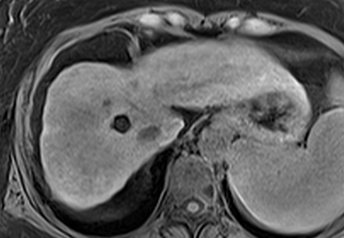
MRI of the liver with an extracellular gadolinium agent, seven matched axial images.
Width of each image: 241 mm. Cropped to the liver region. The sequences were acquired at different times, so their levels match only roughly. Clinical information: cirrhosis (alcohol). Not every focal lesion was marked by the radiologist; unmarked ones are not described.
(1/7) Fat-suppressed T1 before contrast. The 11 mm nodule in segment 8 has no correlate on pre-contrast T1.
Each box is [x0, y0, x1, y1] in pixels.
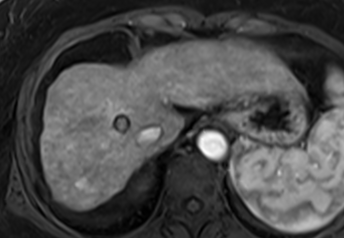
(2/7) Fat-suppressed T1, arterial phase. The nodule shows arterial phase hyperenhancement. Bounding box of the nodule: [75, 177, 85, 188].
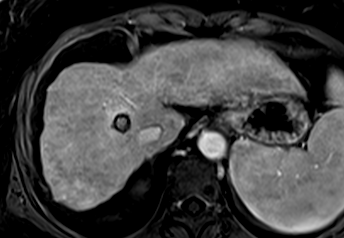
(3/7) T1 fat-sat after contrast, portal venous phase. The nodule remains hyperintense to the liver in the portal venous phase without washout and has no enhancing capsule. The nodule lies within [75, 181, 84, 187].
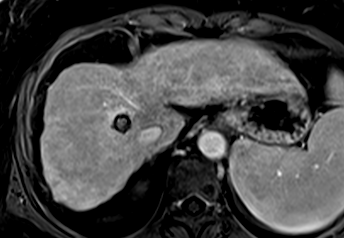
(4/7) Delayed phase T1 with fat suppression. The nodule shows no washout in the delayed phase. Position of the nodule: [78, 178, 86, 188].
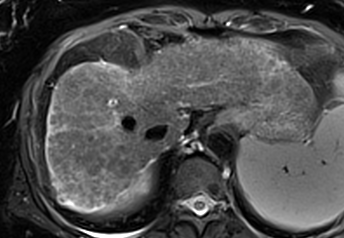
(5/7) T2 fat-sat. The nodule has no correlate on T2.
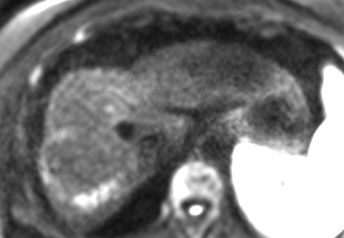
(6/7) DWI at high b-value, b800. The nodule cannot be told from the liver on high b-value diffusion.
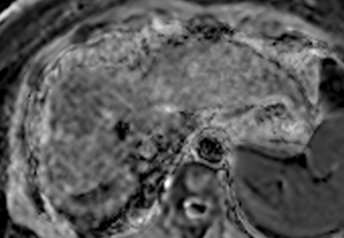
(7/7) Apparent diffusion coefficient map. The nodule is not visible on the ADC map.
Description: There is no restricted diffusion. It is small, is seen only after contrast and enhances in the arterial phase without washout, which fits nodule-like arterial phase hyperenhancement (NAPH).
Conclusion: 11 mm nodule in segment 8. LR-3, intermediate probability of malignancy. The radiologist's working diagnosis was a dysplastic nodule.